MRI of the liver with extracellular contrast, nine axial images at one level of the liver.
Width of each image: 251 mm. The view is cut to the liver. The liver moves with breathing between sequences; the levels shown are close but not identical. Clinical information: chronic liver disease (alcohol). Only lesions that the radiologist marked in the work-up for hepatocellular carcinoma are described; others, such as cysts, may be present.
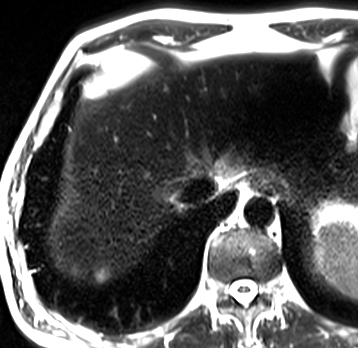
1. Single-shot T2 without fat suppression.
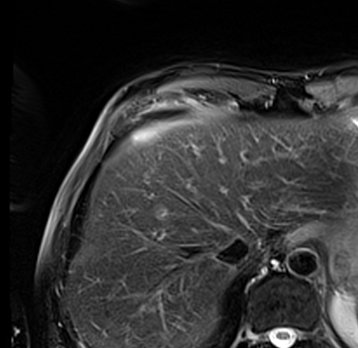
2. Fat-suppressed T2.
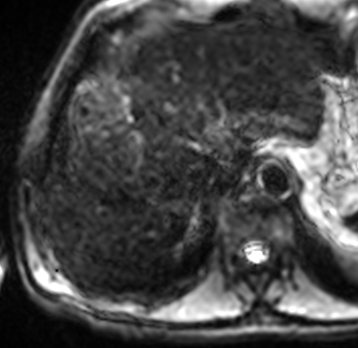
3. DWI at low b-value (b = 50 s/mm²).
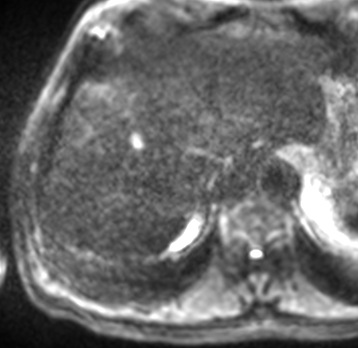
4. DWI at high b-value (b = 800 s/mm²).
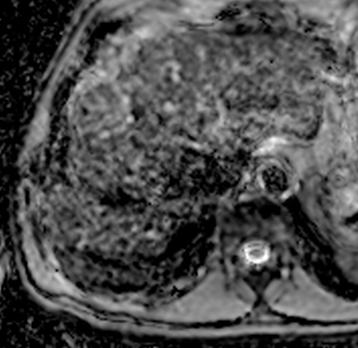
5. ADC map.
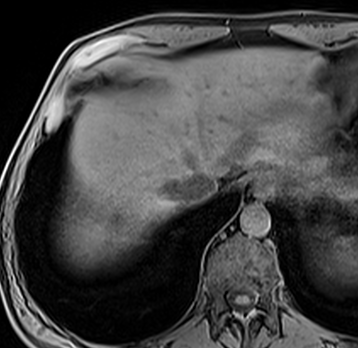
6. Unenhanced T1 fat-sat.
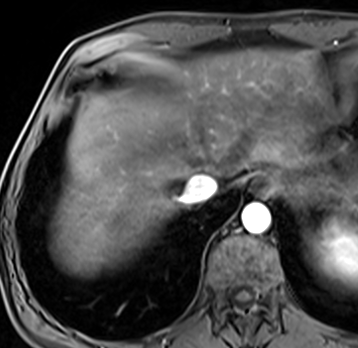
7. Arterial phase T1 with fat suppression.
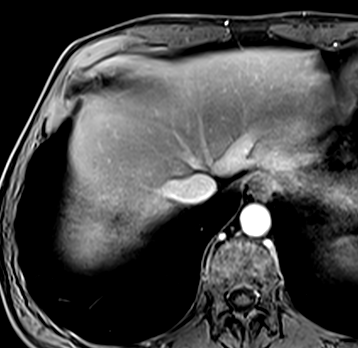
8. Portal venous phase T1 with fat suppression.
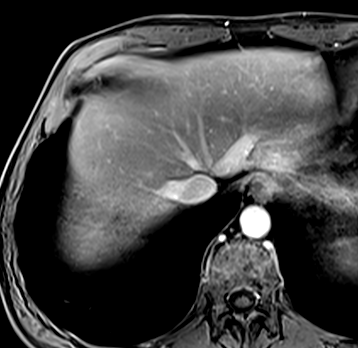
9. Fat-suppressed T1, delayed phase.
Impression: No hepatocellular carcinoma was diagnosed in this patient.